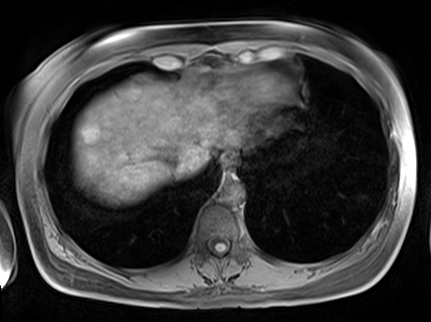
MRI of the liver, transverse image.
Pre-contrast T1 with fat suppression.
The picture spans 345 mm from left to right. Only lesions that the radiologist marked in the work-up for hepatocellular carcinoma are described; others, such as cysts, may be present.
{"findings": "There is a lesion of 16 mm in segment VIII. It is hyperintense on pre-contrast T1.",
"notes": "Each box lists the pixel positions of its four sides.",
"position": "The lesion lies within left=84, top=129, right=99, bottom=144."}